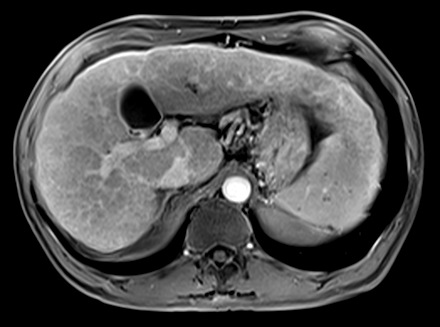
Liver MRI, transverse image.
T1 fat-sat after contrast, delayed phase.
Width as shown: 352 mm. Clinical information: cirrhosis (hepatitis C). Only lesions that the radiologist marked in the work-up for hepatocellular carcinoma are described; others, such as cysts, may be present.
FINDINGS: 1.5 cm segment 7 observation. It is darker than the liver in the delayed phase (washout) and is bordered by an enhancing capsule.
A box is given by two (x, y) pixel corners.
The observation lies within (81, 210)-(90, 222).